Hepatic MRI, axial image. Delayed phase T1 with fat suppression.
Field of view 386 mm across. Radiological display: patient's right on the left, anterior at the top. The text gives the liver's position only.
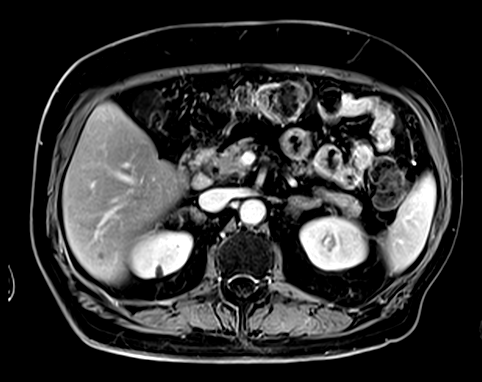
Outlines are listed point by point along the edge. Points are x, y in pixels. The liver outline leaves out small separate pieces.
The outline of the liver runs through 108,102 115,105 140,130 152,147 156,156 167,164 179,176 185,185 185,195 179,204 176,207 151,218 135,235 132,241 131,258 129,260 129,279 126,282 110,281 86,263 80,255 77,254 64,228 64,167 66,165 66,157 72,149 72,146 77,140 80,132 92,117 97,104.